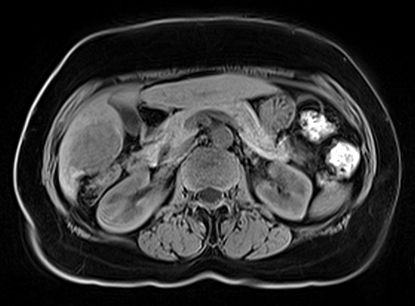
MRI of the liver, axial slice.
Fat-suppressed T1 before contrast.
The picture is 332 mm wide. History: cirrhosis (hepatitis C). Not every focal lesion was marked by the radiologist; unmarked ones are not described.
{"findings": "A 47 mm segment 5 mass is seen. It is hypointense on pre-contrast T1.",
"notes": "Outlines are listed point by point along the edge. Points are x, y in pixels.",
"position": "The outline of the mass runs through 96,123 110,124 117,130 120,136 119,151 110,160 108,165 102,168 91,171 77,169 71,162 72,143 81,130.", "impression": "On the whole exam it was read as LR-5, definitely HCC. Tissue diagnosis: well differentiated HCC."}